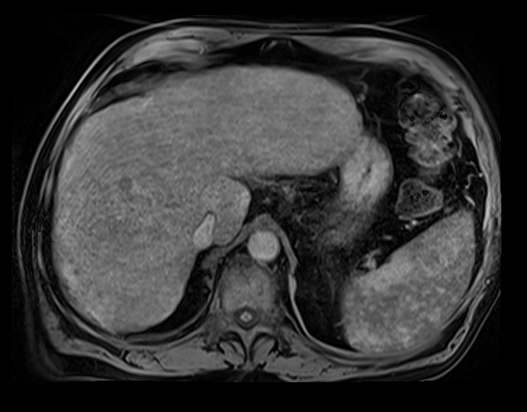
Hepatic MRI, axial image.
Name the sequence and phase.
T1 fat-sat after contrast, arterial phase.
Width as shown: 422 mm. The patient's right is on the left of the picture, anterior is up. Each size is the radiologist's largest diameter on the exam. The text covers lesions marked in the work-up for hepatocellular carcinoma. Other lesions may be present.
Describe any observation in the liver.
No HCC was found on this exam. Known cirrhosis.